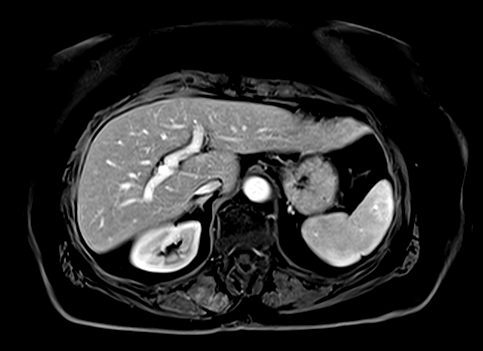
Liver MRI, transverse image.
Fat-suppressed T1, portal venous phase.
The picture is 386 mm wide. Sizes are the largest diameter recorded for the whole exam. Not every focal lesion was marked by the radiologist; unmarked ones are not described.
Summary: No HCC was found on this exam. No cirrhosis was recorded.